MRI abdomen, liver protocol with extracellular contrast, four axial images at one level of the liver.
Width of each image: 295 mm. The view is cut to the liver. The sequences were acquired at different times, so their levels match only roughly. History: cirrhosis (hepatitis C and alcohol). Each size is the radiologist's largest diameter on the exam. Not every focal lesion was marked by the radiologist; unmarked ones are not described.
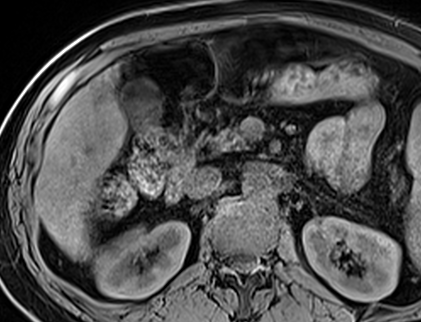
Image 1 of 4: Unenhanced T1 fat-sat. The lesion of 12 mm in segment V cannot be told from the liver on pre-contrast T1.
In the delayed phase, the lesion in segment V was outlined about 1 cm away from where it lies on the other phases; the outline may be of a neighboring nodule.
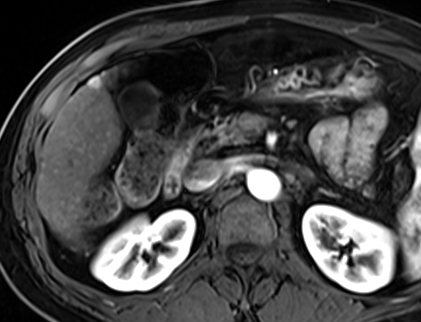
Image 2 of 4: Fat-suppressed T1, arterial phase. The lesion enhances more than the liver in the arterial phase.
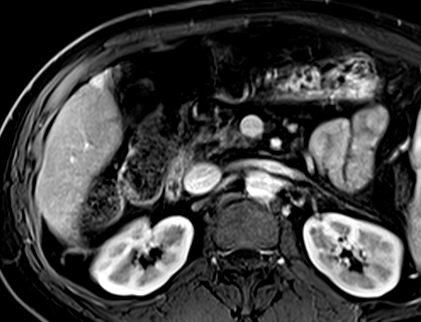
Image 3 of 4: Portal venous phase T1 with fat suppression. The lesion is brighter than the liver in the portal venous phase and has no enhancing capsule.
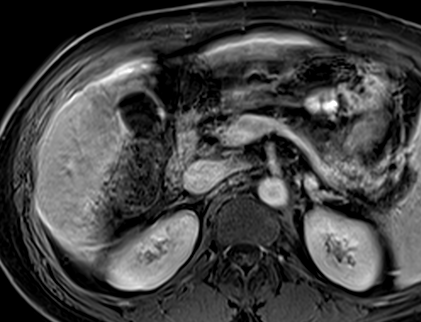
Image 4 of 4: Delayed phase T1 with fat suppression. The lesion is about isointense to the liver in the delayed phase.
The radiologist also recorded washout in the portal venous phase, which is hard to see on these images. LI-RADS category LR-5 (definitely HCC). HCC by imaging criteria.